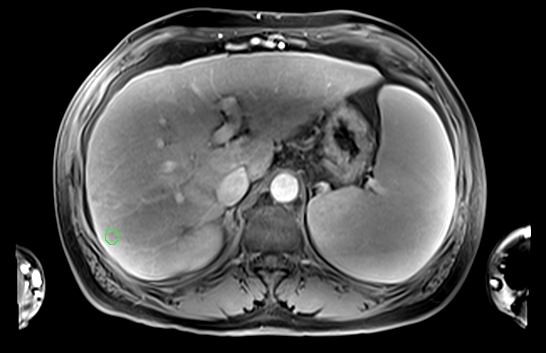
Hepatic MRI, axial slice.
T1 fat-sat after contrast, portal venous phase.
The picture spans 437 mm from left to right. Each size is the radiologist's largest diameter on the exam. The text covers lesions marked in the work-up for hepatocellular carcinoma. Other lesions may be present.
- Findings: There is a 13 mm segment 7 nodule. It is about isointense to the liver in the portal venous phase and is bordered by an enhancing capsule. This slice passes off its center. Washout in the portal venous phase was recorded for this lesion and is subtle at most on this image.
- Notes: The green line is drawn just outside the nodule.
- Impression: With all sequences, the radiologist's category is LI-RADS LR-5. HCC by imaging criteria.